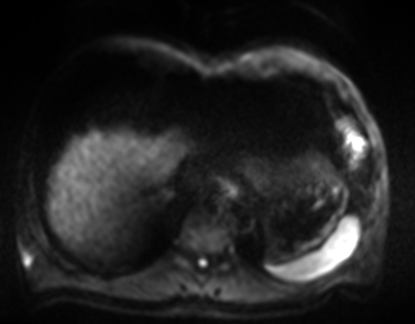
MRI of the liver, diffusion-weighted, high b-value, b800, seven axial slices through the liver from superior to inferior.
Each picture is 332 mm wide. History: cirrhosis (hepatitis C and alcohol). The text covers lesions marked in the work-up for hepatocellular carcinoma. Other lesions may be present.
Image 1 of 7
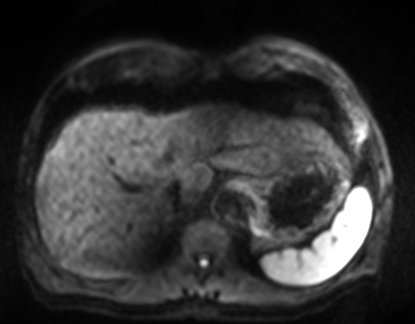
Image 2 of 7
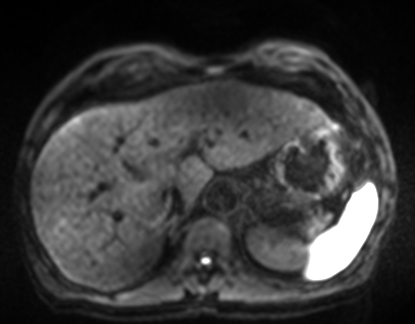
Image 3 of 7
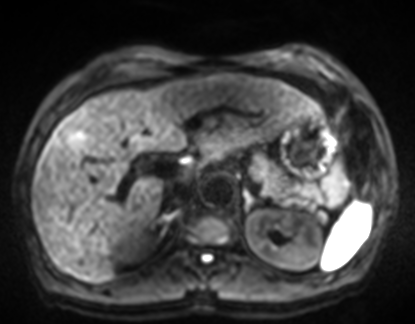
Image 4 of 7: A nodule of 22 mm in segment V has high signal on high b-value diffusion.
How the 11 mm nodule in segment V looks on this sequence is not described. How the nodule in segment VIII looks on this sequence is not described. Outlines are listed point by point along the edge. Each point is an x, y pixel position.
The outline of the 22 mm nodule in segment V runs through 77,132 83,132 85,134 85,144 79,152 74,152 70,147 68,138.
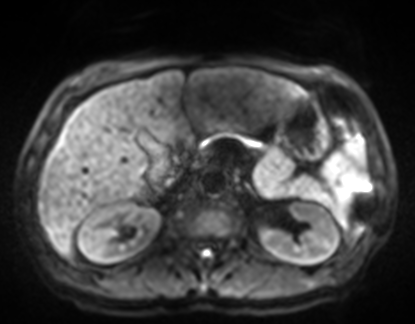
Image 5 of 7
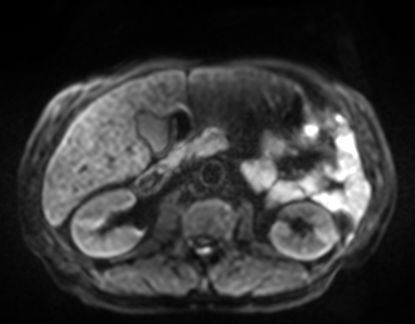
Image 6 of 7
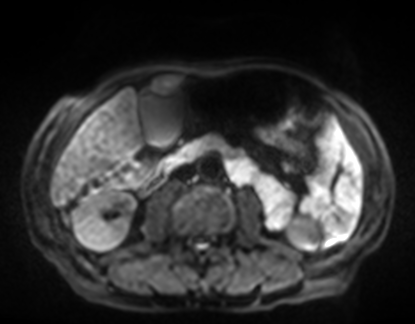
Image 7 of 7
Marked on the whole exam (three): nodule of 17 mm in segment VIII, LR-5, HCC by imaging; 11 mm nodule in segment V, LR-5, HCC by imaging; nodule of 22 mm in segment V, LR-5, biopsy-proven HCC. Multiple tumors, early stage by the Barcelona criteria. The radiologist recorded mild cirrhotic distortion.